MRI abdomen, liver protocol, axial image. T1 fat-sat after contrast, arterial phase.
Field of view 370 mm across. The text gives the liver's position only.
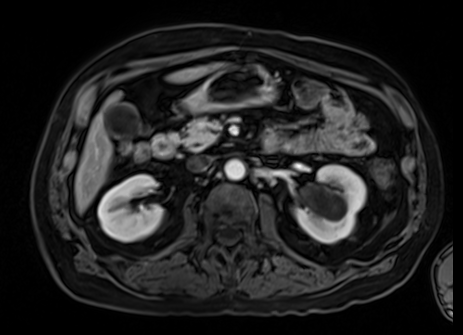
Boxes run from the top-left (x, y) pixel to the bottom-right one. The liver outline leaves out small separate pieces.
Bounding box of the liver: (77, 111) to (115, 208). A separate part of the liver in this plane: (172, 65) to (207, 78).